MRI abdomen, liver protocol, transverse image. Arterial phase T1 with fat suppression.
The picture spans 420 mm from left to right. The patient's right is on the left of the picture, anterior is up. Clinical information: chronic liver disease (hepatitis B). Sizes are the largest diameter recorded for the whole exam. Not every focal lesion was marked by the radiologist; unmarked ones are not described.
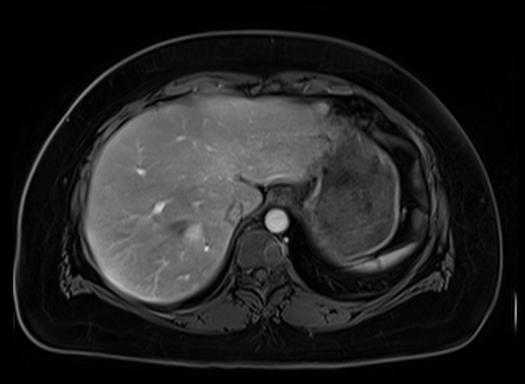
FINDINGS: 2.1 cm segment VII observation. It shows arterial phase hyperenhancement.
Summary: With all sequences, the radiologist's category is LR-5, definitely HCC. Biopsy: well differentiated hepatocellular carcinoma.